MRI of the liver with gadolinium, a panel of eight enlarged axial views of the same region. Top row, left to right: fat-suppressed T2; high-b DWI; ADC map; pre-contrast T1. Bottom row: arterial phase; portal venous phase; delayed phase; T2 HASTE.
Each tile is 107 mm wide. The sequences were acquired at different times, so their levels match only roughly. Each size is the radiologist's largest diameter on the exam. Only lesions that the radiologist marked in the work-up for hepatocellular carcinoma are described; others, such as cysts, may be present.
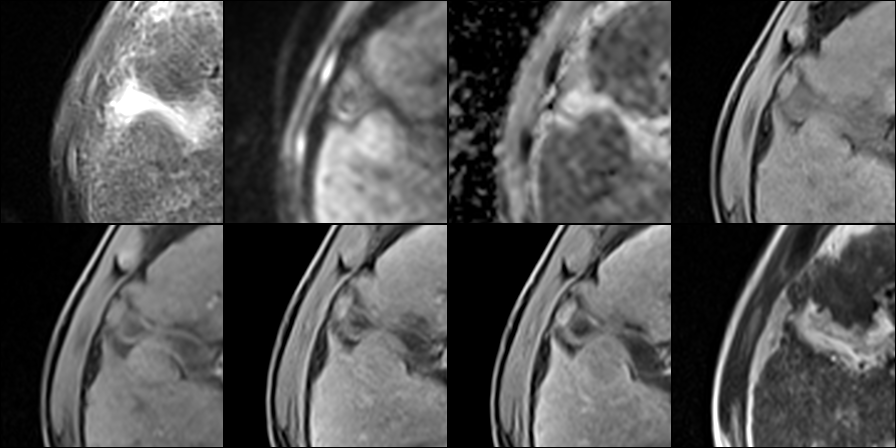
Description: There is a lesion of 29 mm in segment 5. It has nearly the same signal as the liver on T2. It is brighter than the liver on high b-value diffusion. It can be seen on the ADC map. It has nearly the same signal as the liver on pre-contrast T1. It is brighter than the liver in the arterial phase. It has nearly the same signal as the liver in the portal venous phase. It is darker than the liver in the delayed phase (washout). An enhancing capsule was recorded for this lesion.
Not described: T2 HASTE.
Conclusion: 29 mm lesion in segment 5. LR-5 (definitely HCC). Tissue diagnosis: well differentiated HCC.